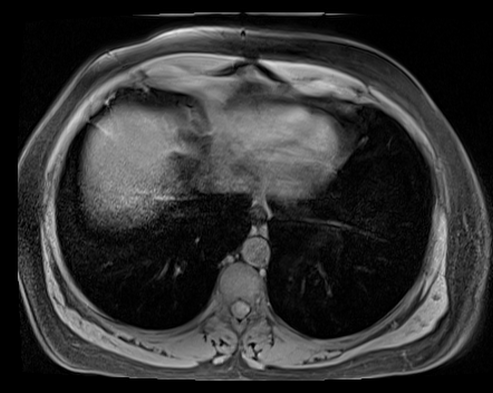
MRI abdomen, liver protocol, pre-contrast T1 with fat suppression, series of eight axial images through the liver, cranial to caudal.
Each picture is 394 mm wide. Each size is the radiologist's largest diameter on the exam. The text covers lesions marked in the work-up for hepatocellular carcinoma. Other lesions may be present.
Image 1 of 8
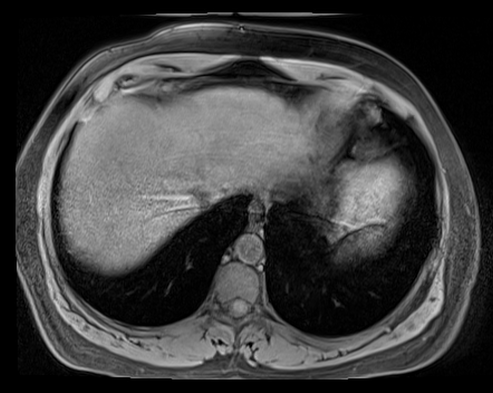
Image 2 of 8
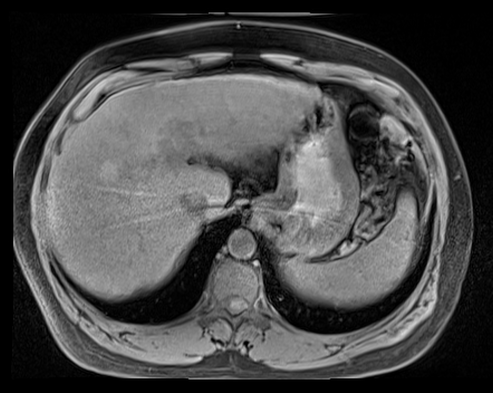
Image 3 of 8: A segment VIII lesion is about isointense to the liver on pre-contrast T1.
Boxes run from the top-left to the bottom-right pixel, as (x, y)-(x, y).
The lesion in segment VIII lies within (83, 159)-(119, 192).
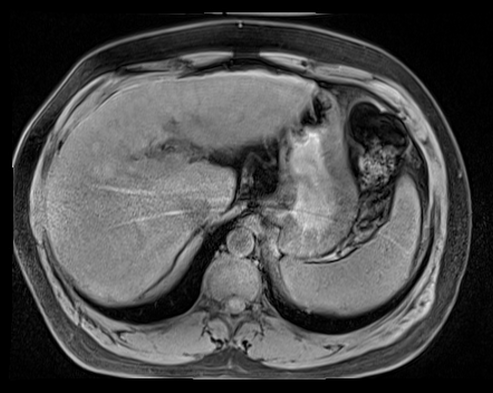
Image 4 of 8: The lesion in segment VIII is seen again. Position of the lesion in segment VIII: (82, 167)-(111, 191). A lesion in segment V has nearly the same signal as the liver on pre-contrast T1. Position of the lesion in segment V: (87, 144)-(97, 156). A lesion of 11 mm in segment VI is about isointense to the liver on pre-contrast T1. Bounding box of the lesion in segment VI: (133, 222)-(144, 232).
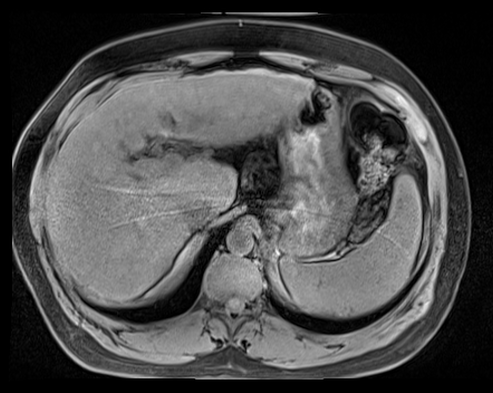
Image 5 of 8: The lesion in segment VIII is seen again. The lesion in segment VIII lies within (86, 167)-(109, 193). The lesion in segment V is seen again. Position of the lesion in segment V: (89, 146)-(94, 156). The lesion in segment VI is seen again. Bounding box of the lesion in segment VI: (133, 221)-(144, 233).
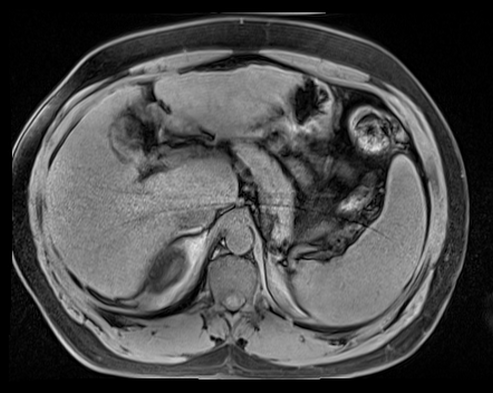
Image 6 of 8
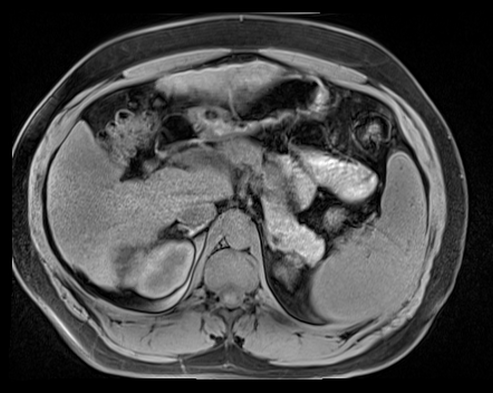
Image 7 of 8
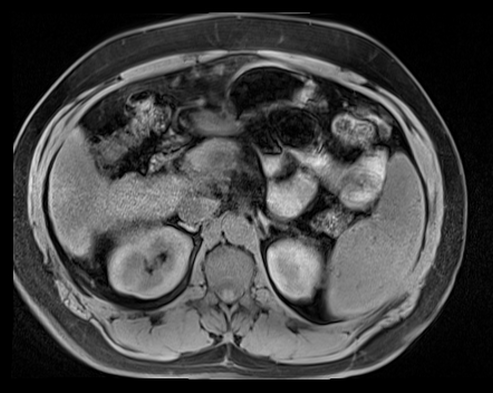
Image 8 of 8
Marked on the whole exam (three): lesion in segment VIII, LR-5, HCC by imaging; 11 mm lesion in segment VI, LR-3, presumed dysplastic nodule; lesion in segment V, LR-3, presumed dysplastic nodule. Single tumor, early stage by the Barcelona criteria. The liver is cirrhotic. Background liver as recorded for the exam: moderate cirrhotic distortion.